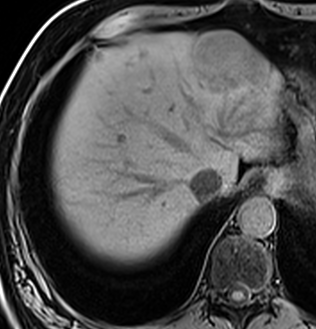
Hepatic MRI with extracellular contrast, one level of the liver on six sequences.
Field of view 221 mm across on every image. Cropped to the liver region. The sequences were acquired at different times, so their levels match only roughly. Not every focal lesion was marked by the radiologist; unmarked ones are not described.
1. Unenhanced T1 fat-sat. A mass of 62 mm in segments 2 and 3 has low signal on pre-contrast T1.
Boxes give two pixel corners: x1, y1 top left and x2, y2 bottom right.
Position of the mass: x1=192 y1=30 x2=262 y2=86.
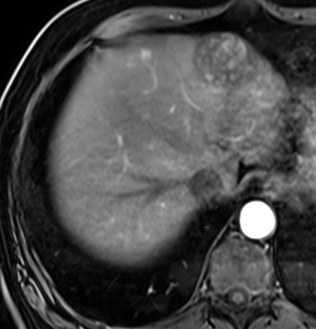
2. Arterial phase, first of three in one breath-hold.
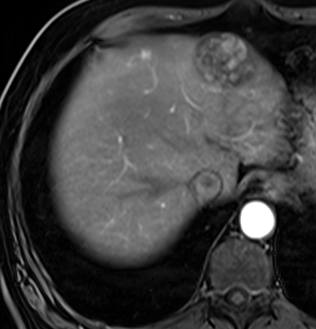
3. Arterial phase, second of three in one breath-hold. The mass is darker than the liver in the arterial phase. The mass lies within x1=192 y1=34 x2=263 y2=89.
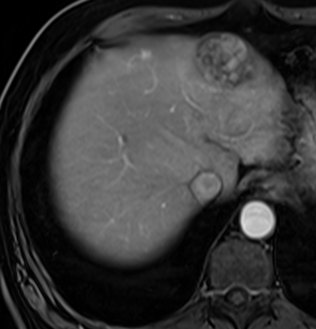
4. Third of three arterial acquisitions. The mass is darker than the liver in the arterial phase. The mass lies within x1=193 y1=34 x2=272 y2=88.
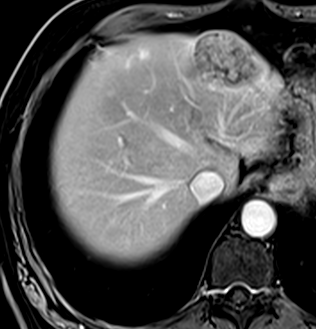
5. Fat-suppressed T1, portal venous phase. The mass washes out in the portal venous phase. Bounding box of the mass: x1=193 y1=31 x2=264 y2=87.
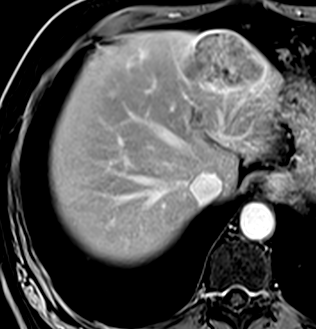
6. Fat-suppressed T1, delayed phase. The mass is darker than the liver in the delayed phase (washout). The mass lies within x1=193 y1=34 x2=264 y2=90.
An enhancing capsule was recorded for this lesion. Arterial phase hyperenhancement was recorded for this lesion but is not obvious on these images. Major features: arterial phase hyperenhancement, washout and an enhancing capsule. Further features on the exam: mosaic architecture and necrosis. LR-5 (definitely HCC). HCC by imaging criteria.